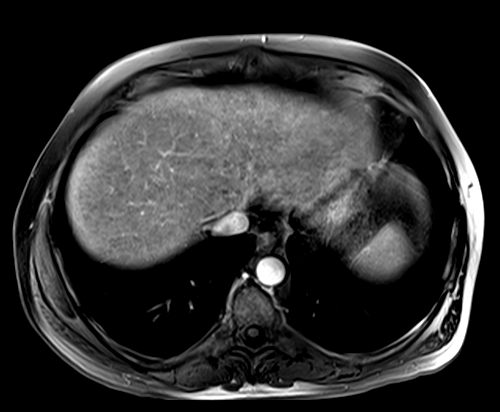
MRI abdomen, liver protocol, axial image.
T1 fat-sat after contrast, portal venous phase.
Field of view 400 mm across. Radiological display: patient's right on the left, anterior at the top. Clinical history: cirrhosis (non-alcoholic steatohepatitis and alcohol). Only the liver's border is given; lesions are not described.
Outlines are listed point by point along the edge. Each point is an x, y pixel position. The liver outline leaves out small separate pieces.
Liver outline: 189,83 268,83 274,86 292,88 295,91 301,91 305,94 315,94 326,101 334,102 339,107 353,111 359,116 365,116 368,119 369,123 373,127 375,139 383,155 381,166 370,173 348,195 340,198 333,204 317,221 312,223 308,221 303,221 301,223 299,221 284,218 278,214 258,214 254,212 247,218 244,218 231,226 226,231 217,232 204,237 191,249 178,254 163,264 148,265 140,268 115,268 95,259 85,248 76,234 73,223 66,210 65,171 68,165 81,144 86,141 120,107 158,90 173,88 179,85 187,85.